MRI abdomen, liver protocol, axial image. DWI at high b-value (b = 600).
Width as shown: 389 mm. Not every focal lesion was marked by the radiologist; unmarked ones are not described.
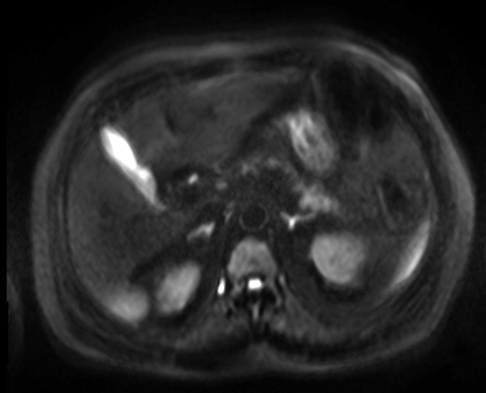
Findings: This image shows a lesion of 50 mm in segments 6 and 7. It is brighter than the liver on high b-value diffusion. This slice passes off its center.
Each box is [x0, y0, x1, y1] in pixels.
Position of the lesion: [116, 291, 146, 320].
Conclusion: Reading of the full exam: LI-RADS LR-5. Diagnosed as hepatocellular carcinoma on imaging.